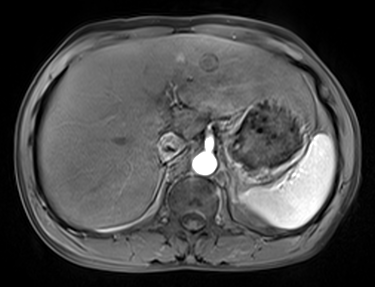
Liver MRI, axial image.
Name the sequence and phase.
T1 fat-sat after contrast, arterial phase.
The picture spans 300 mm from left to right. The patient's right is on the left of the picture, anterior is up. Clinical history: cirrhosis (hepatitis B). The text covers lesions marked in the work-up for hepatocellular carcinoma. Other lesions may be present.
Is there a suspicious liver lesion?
This image shows a nodule of 12 mm in segment II. It enhances more than the liver in the arterial phase. It is cut away from its widest part here. Nodule of 18 mm in segment II. It is darker than the liver in the arterial phase. Arterial phase hyperenhancement was recorded for this lesion but is not obvious on this image.
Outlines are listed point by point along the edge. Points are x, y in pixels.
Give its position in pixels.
Outline of the 12 mm nodule in segment II: 180,53 184,57 182,61 178,61 178,56. Outline of the 18 mm nodule in segment II: 206,53 212,53 218,60 217,67 211,71 205,70 200,65 200,61.